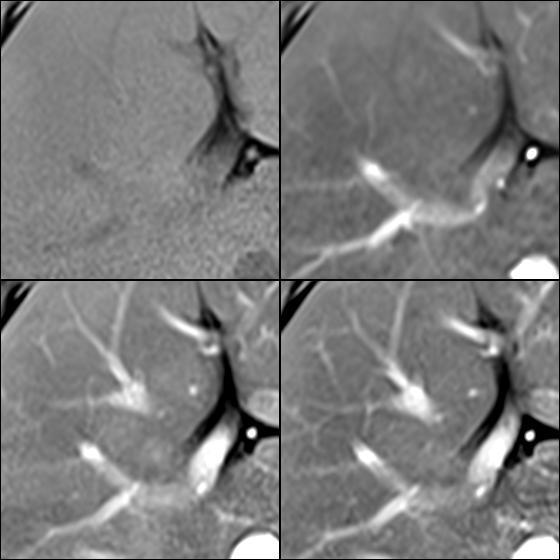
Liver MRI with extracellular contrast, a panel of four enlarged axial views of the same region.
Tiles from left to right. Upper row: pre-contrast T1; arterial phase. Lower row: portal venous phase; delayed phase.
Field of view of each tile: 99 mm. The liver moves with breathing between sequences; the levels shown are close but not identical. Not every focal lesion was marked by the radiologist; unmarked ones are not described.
Impression: No HCC was found on this exam. Known cirrhosis.